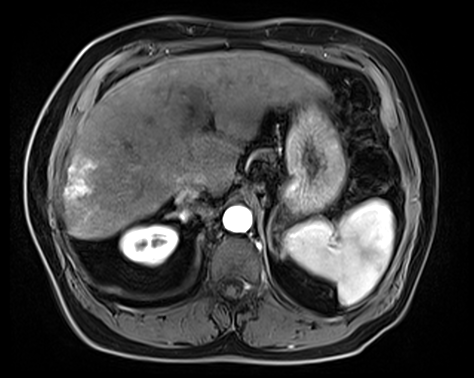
Hepatic MRI, transverse image.
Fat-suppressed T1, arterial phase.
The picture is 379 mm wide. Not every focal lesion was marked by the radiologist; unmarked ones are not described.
There is a 63 mm lesion in segments 5, 6, 7 and 8. It is hyperenhancing in the arterial phase. It is cut away from its widest part here.
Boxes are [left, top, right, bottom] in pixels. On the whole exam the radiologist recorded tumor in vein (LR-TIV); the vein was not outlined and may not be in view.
Position of the lesion: [63, 148, 96, 199]. Biopsy showed hepatocellular carcinoma.